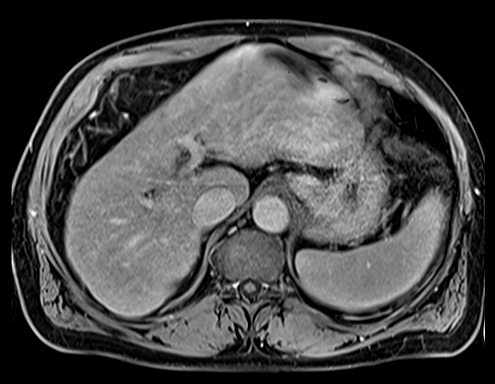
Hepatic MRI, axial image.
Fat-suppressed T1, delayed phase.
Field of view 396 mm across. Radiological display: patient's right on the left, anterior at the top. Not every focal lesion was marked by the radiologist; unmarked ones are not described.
- Findings: 21 mm lesion in segment 6. It has nearly the same signal as the liver in the delayed phase and is bordered by an enhancing capsule. The radiologist also recorded washout in the delayed phase, which is at most subtle on this image.
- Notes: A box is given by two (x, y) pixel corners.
- Position: Position of the lesion: (163, 188)-(183, 212).
- Impression: Reading of the full exam: LI-RADS category LR-5 (definitely HCC). Biopsy: well differentiated hepatocellular carcinoma.